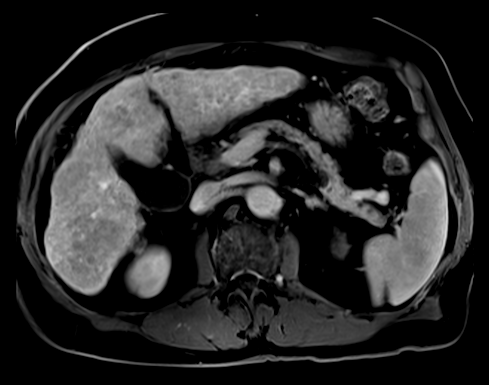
MRI abdomen, liver protocol, axial image.
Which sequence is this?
T1 fat-sat after contrast, delayed phase.
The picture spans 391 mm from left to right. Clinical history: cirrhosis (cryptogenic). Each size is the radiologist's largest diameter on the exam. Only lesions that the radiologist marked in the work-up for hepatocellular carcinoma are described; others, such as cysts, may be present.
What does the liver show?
A 45 mm segment 4 lesion is seen. It shows subtle washout in the delayed phase.
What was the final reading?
On the whole exam it was read as LI-RADS category LR-5 (definitely HCC). HCC by imaging criteria.